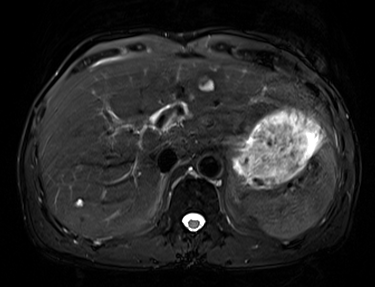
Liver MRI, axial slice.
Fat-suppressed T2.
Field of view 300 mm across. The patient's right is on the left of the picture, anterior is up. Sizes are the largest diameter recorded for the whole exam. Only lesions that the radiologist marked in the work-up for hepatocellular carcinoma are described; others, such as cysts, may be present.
Findings: 18 mm segment II observation. It has high signal on T2.